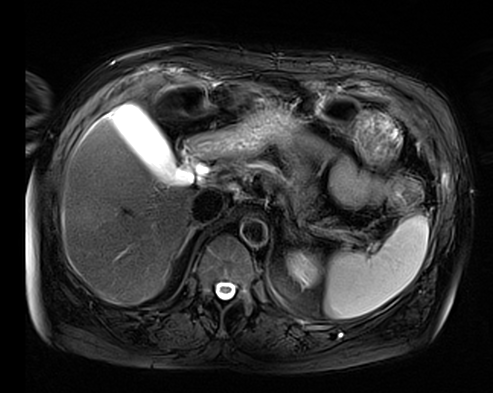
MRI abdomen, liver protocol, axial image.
Fat-suppressed T2.
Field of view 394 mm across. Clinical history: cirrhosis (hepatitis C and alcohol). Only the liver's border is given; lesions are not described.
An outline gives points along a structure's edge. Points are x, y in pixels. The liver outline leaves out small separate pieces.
The liver's border passes through 104,118 107,120 116,137 144,173 171,190 183,190 190,193 189,214 172,257 168,278 149,297 138,300 129,300 126,302 119,302 106,297 83,280 68,259 64,245 65,178 67,175 68,164 85,133.